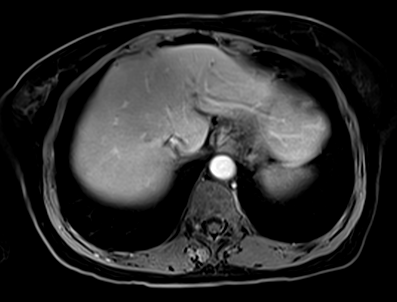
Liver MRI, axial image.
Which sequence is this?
T1 fat-sat after contrast, portal venous phase.
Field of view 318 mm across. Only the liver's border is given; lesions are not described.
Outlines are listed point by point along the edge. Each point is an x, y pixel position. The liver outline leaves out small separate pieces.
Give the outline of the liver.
The outline of the liver runs through (199, 44) (214, 47) (239, 62) (252, 75) (262, 81) (298, 90) (306, 95) (327, 120) (330, 128) (330, 134) (324, 145) (317, 153) (303, 162) (285, 162) (279, 159) (268, 147) (249, 117) (242, 113) (218, 114) (196, 105) (193, 107) (193, 111) (208, 119) (205, 135) (199, 147) (193, 151) (185, 151) (181, 146) (181, 140) (177, 137) (170, 137) (166, 141) (173, 155) (169, 168) (169, 183) (166, 190) (157, 199) (136, 205) (117, 205) (93, 196) (72, 173) (69, 161) (69, 143) (78, 122) (99, 92) (114, 65) (124, 59) (151, 57) (157, 50) (197, 46).